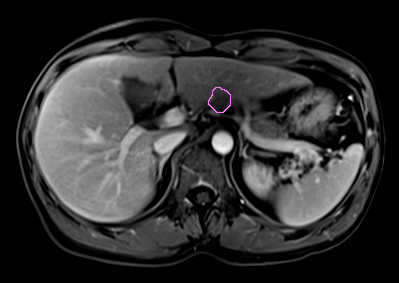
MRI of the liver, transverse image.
Fat-suppressed T1, portal venous phase.
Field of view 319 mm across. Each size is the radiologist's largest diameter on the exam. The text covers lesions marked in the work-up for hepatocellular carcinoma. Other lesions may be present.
18 mm nodule in segment 3. It is darker than the liver in the portal venous phase (washout). An enhancing capsule in the portal venous phase was recorded for this lesion.
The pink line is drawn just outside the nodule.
With all sequences, the radiologist's category is LR-5, definitely HCC. Tissue diagnosis: moderately differentiated HCC.